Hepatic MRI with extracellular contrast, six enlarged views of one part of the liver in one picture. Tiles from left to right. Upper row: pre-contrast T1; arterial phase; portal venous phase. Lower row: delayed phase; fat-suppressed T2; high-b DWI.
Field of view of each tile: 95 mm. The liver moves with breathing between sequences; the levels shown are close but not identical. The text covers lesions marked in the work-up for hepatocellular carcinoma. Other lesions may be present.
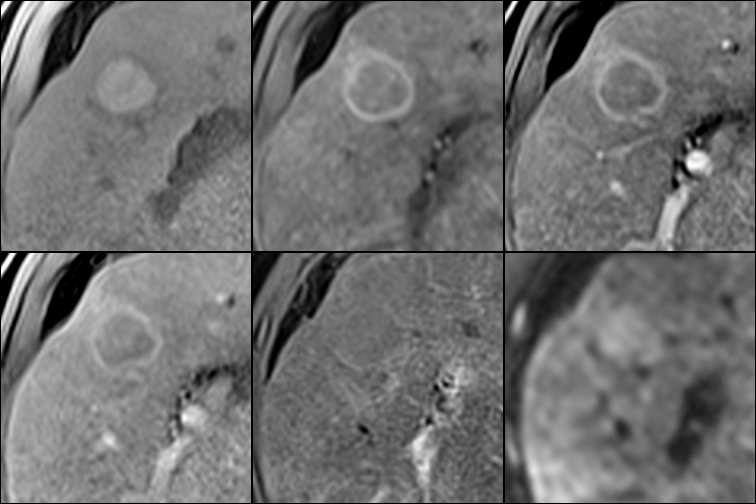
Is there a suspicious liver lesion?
This image shows a 28 mm lesion in segment 8. It has high signal on pre-contrast T1. It is hyperintense in the arterial phase. It is about isointense to the liver in the portal venous phase and is bordered by an enhancing capsule. It is about isointense to the liver in the delayed phase. It has nearly the same signal as the liver on T2. It is hyperintense on high b-value diffusion.
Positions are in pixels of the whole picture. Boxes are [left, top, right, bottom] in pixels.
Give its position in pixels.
On the portal venous phase tile, the lesion lies within [596, 52, 667, 120].
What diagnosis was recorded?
28 mm segment 8 lesion. Major LI-RADS features recorded: arterial phase hyperenhancement and an enhancing capsule. LR-5, definitely HCC. HCC by imaging criteria.